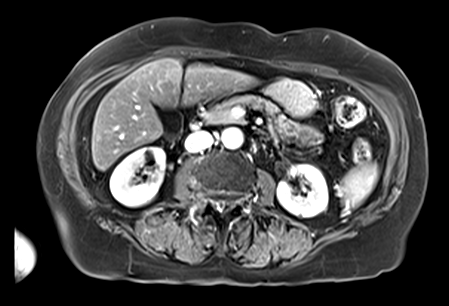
MRI abdomen, liver protocol, axial image.
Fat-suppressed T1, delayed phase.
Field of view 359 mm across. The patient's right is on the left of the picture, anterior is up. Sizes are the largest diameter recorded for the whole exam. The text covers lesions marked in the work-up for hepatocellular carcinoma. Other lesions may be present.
Reading: There is an observation of 14 mm in segment IV. It is brighter than the liver in the delayed phase. The radiologist also recorded an enhancing capsule in the delayed phase. Washout in the delayed phase was recorded for this lesion but is not obvious on this image.
Conclusion: On the whole exam it was read as LR-5, definitely HCC. Biopsy showed well differentiated hepatocellular carcinoma.